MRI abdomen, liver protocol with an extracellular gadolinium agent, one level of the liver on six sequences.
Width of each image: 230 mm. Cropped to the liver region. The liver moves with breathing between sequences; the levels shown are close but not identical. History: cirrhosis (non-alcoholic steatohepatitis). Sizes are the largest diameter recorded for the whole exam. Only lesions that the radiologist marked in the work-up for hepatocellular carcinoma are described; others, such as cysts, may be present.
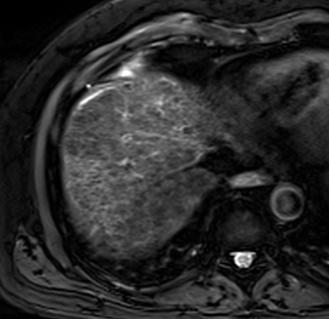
Image 1: T2 fat-sat. The observation of 9 mm in segment 8 has no correlate on T2.
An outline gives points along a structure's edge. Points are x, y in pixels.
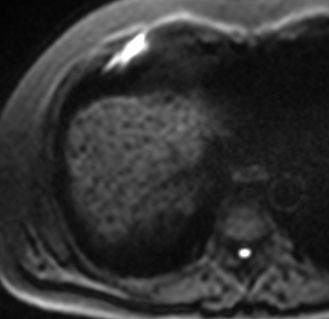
Image 2: Diffusion-weighted, high b-value, b800. The observation in segment 8 has no correlate on high b-value diffusion.
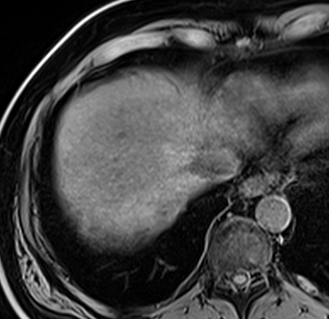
Image 3: Unenhanced T1 fat-sat. The observation in segment 8 is slightly brighter than the liver on pre-contrast T1. Outline of the observation in segment 8: (98, 145) (103, 145) (101, 151) (96, 149).
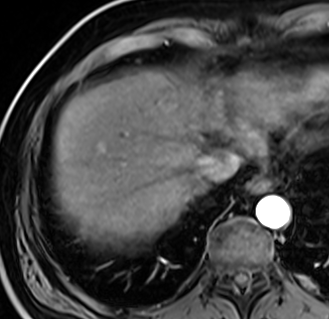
Image 4: T1 fat-sat after contrast, arterial phase. The observation in segment 8 is hyperintense in the arterial phase. Outline of the observation in segment 8: (100, 142) (105, 144) (104, 153) (98, 151) (97, 145).
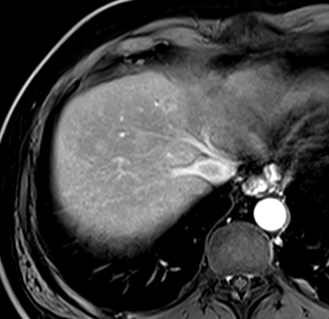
Image 5: Portal venous phase T1 with fat suppression. The observation in segment 8 does not wash out in the portal venous phase and has no enhancing capsule. The outline of the observation in segment 8 runs through (98, 143) (105, 143) (105, 150) (103, 152) (98, 150).
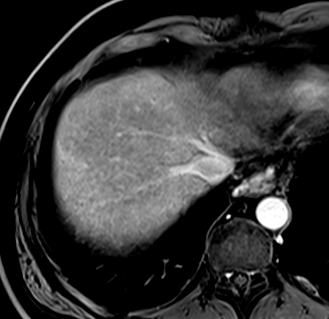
Image 6: T1 fat-sat after contrast, delayed phase. The observation in segment 8 has no correlate in the delayed phase.
LR-3 (intermediate probability of malignancy). The radiologist's working diagnosis was a dysplastic nodule. Another marked finding is a 1.2 cm observation in segment 4 (LR-5, HCC by imaging).